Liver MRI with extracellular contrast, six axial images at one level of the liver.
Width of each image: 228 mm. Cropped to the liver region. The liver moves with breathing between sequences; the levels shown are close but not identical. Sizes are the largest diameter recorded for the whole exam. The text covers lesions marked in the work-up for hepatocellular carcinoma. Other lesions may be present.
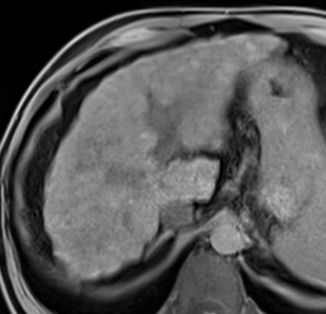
(1/6) Unenhanced T1 fat-sat.
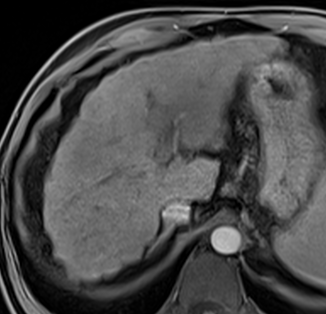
(2/6) Arterial phase T1 with fat suppression.
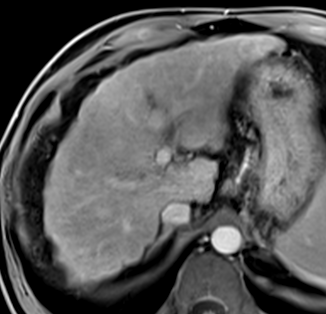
(3/6) T1 fat-sat after contrast, portal venous phase.
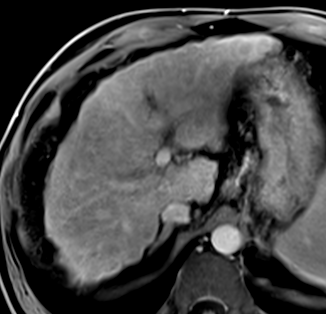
(4/6) Delayed phase T1 with fat suppression.
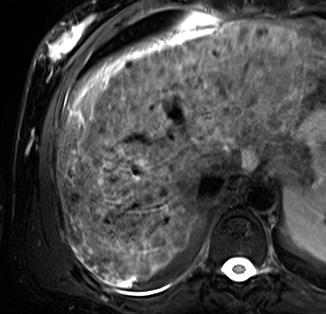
(5/6) Fat-suppressed T2.
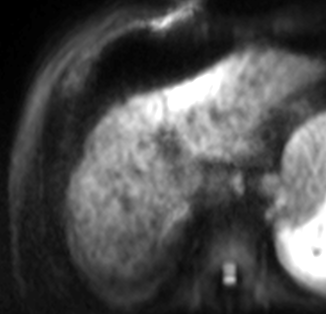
(6/6) DWI at high b-value (b = 800).
- Impression: This patient had no HCC. Known cirrhosis.